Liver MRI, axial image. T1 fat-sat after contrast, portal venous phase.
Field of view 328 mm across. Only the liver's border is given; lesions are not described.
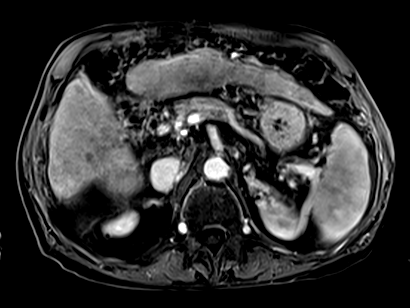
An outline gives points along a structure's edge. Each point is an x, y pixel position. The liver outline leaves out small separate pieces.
The outline of the liver runs through (82, 72) (86, 77) (90, 90) (101, 96) (110, 104) (123, 130) (126, 144) (129, 147) (129, 153) (142, 169) (144, 182) (138, 190) (138, 193) (134, 195) (116, 195) (114, 193) (109, 193) (99, 187) (95, 180) (84, 192) (71, 199) (63, 199) (54, 188) (50, 172) (51, 131) (60, 106) (65, 98) (66, 91). Another part of it: (199, 50) (209, 50) (234, 63) (251, 59) (263, 66) (277, 68) (287, 75) (297, 86) (307, 90) (310, 98) (330, 110) (331, 114) (323, 114) (313, 110) (296, 101) (294, 98) (285, 97) (279, 94) (255, 91) (253, 89) (246, 88) (240, 83) (234, 82) (223, 83) (210, 88) (184, 89) (182, 91) (176, 91) (165, 95) (141, 94) (127, 86) (127, 80) (130, 77) (130, 74) (138, 66) (148, 63) (160, 63) (184, 56) (191, 56).